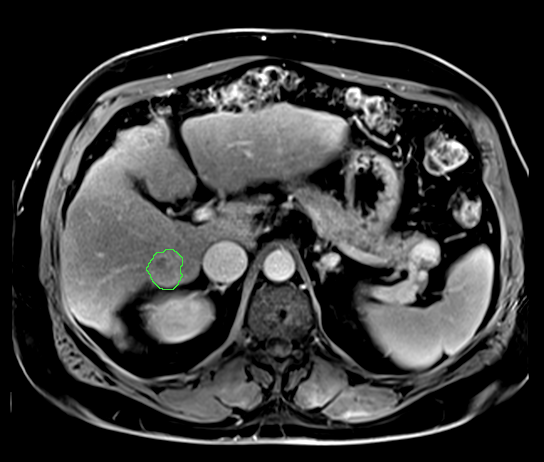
Hepatic MRI, axial image.
Fat-suppressed T1, delayed phase.
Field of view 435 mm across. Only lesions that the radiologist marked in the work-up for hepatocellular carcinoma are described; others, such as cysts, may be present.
Findings: A 3.2 cm segment VI mass is seen. It has nearly the same signal as the liver in the delayed phase and has an enhancing capsule. Washout in the delayed phase was recorded for this lesion and is subtle at most on this image.
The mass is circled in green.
Summary: With all sequences, the radiologist's category is LI-RADS category LR-5 (definitely HCC). Diagnosed as hepatocellular carcinoma on imaging.